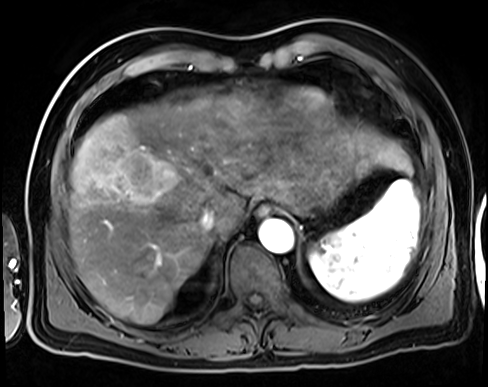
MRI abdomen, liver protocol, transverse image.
Fat-suppressed T1, arterial phase.
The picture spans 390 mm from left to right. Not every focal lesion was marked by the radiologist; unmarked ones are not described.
Mass of 70 mm in segment VIII. It enhances more than the liver in the arterial phase.
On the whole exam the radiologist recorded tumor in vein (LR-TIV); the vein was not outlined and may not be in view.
Recorded diagnosis: HCC.